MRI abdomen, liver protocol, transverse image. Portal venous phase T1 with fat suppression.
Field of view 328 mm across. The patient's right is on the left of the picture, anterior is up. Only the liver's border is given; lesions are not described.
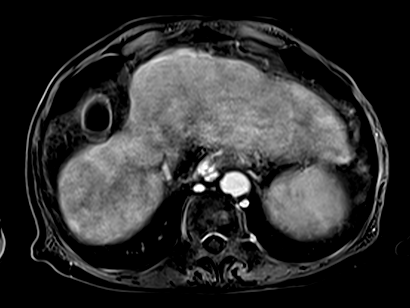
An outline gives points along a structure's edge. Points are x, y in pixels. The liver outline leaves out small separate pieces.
The outline of the liver runs through 181,50 212,56 227,62 242,63 257,71 268,81 298,87 315,98 337,120 343,132 344,145 349,152 346,160 337,162 322,157 299,154 277,157 271,156 260,149 244,149 228,144 212,143 200,138 190,138 181,145 173,168 167,159 166,153 163,153 160,157 156,166 163,184 160,195 150,212 136,226 126,235 112,241 94,241 85,238 69,224 63,209 60,177 66,163 84,148 109,141 126,132 130,126 132,78 135,72 153,59.